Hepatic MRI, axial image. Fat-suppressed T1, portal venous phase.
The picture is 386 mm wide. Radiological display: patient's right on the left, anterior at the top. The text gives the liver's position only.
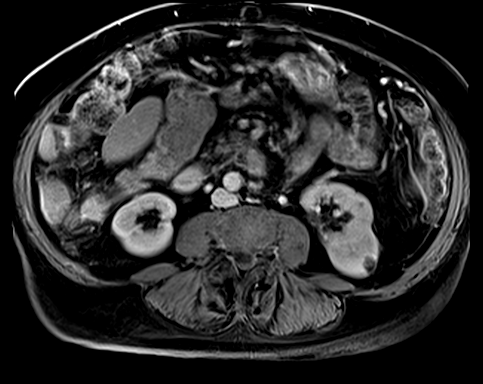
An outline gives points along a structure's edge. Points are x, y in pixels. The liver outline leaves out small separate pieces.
Liver outline: (151, 101) (157, 101) (159, 103) (159, 110) (157, 112) (156, 122) (145, 140) (134, 150) (114, 158) (109, 158) (106, 155) (106, 146) (115, 128) (139, 105).